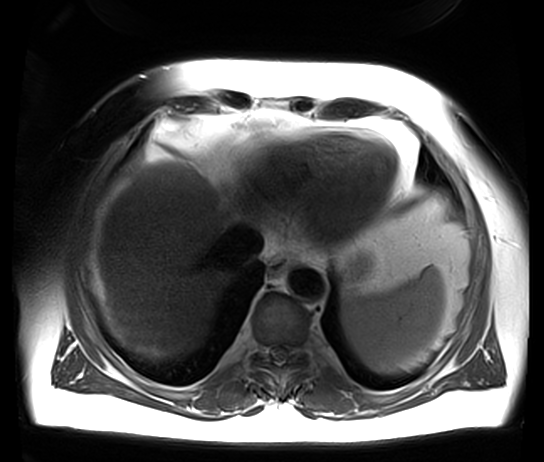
MRI abdomen, liver protocol, transverse image.
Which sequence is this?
T2, fat suppression incomplete.
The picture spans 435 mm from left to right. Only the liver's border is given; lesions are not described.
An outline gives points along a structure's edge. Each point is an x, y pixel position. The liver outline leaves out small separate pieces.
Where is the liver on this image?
Liver outline: (163, 155) (172, 155) (182, 158) (197, 170) (205, 173) (206, 177) (211, 180) (222, 195) (224, 205) (226, 207) (226, 221) (219, 229) (214, 241) (197, 257) (199, 261) (206, 266) (212, 266) (220, 261) (224, 261) (226, 266) (216, 288) (197, 315) (186, 338) (180, 344) (172, 347) (150, 349) (148, 347) (132, 344) (123, 339) (116, 332) (113, 323) (109, 318) (108, 310) (99, 288) (98, 265) (94, 259) (94, 248) (98, 237) (101, 216) (108, 209) (108, 202) (111, 197) (138, 168) (152, 158).